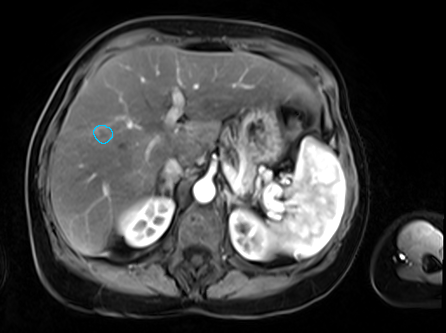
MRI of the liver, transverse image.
Arterial phase T1 with fat suppression.
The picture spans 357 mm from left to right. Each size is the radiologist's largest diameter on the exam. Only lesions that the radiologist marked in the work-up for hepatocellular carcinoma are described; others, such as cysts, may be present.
A 12 mm segment VIII lesion is seen. It enhances at its periphery in the arterial phase.
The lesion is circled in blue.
Reading of the full exam: LR-4 (probably HCC). Tissue diagnosis: moderately differentiated HCC.